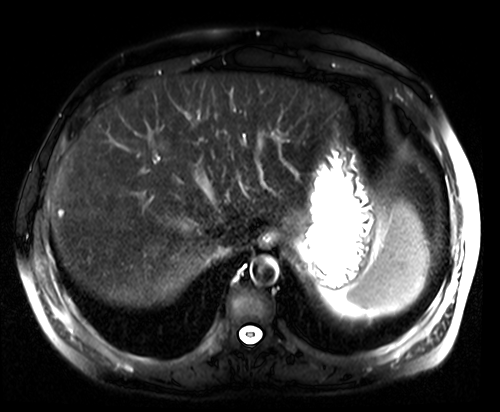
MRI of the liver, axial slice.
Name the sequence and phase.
T2 fat-sat.
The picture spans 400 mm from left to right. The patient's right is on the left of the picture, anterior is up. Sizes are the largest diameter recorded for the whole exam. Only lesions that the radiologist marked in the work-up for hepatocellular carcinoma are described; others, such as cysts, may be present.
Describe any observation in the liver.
Lesion of 28 mm in segment II. It is hyperintense on T2. It is cut away from its widest part here.
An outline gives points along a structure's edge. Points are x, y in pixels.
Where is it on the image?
Outline of the lesion: (294, 213) (299, 213) (304, 218) (304, 222) (300, 229) (288, 230) (283, 226) (282, 218).
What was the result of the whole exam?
On the whole exam it was read as LI-RADS category LR-5 (definitely HCC). HCC by imaging criteria.